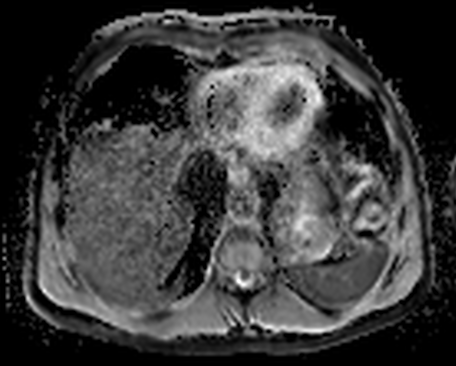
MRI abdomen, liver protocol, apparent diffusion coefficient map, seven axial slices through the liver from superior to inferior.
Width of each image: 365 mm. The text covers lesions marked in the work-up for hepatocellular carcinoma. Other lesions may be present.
Image 1 of 7
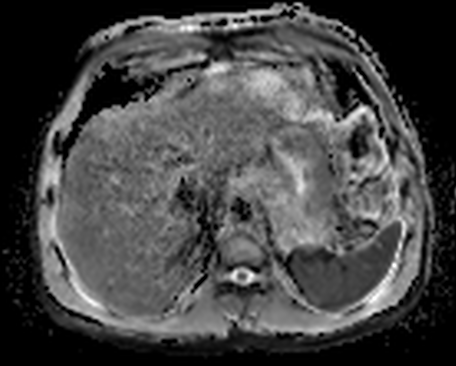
Image 2 of 7
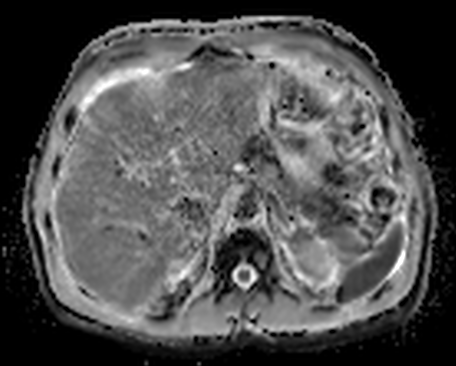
Image 3 of 7
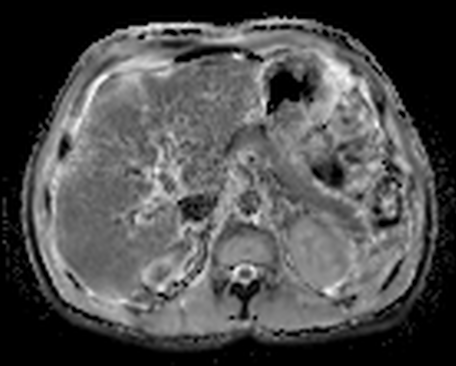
Image 4 of 7
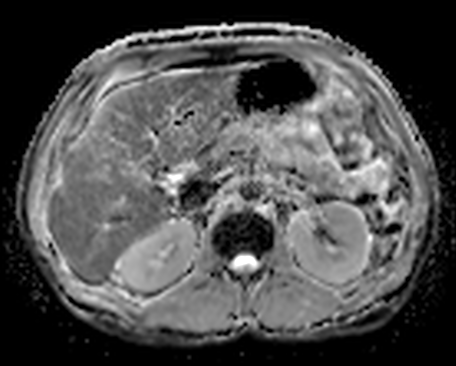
Image 5 of 7
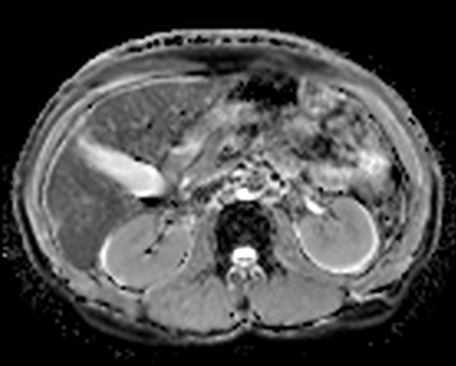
Image 6 of 7
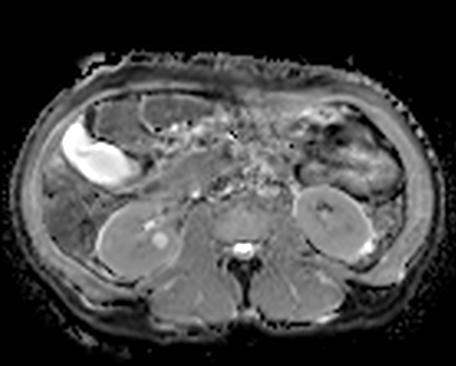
Image 7 of 7
{"impression": "No hepatocellular carcinoma was diagnosed in this patient. No cirrhosis was recorded."}